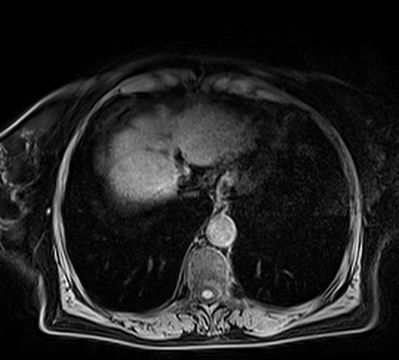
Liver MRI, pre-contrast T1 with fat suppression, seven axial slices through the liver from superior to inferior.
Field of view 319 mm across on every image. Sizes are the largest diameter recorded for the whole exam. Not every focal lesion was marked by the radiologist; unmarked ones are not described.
Image 1 of 7
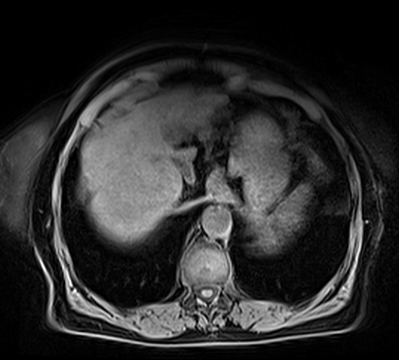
Image 2 of 7
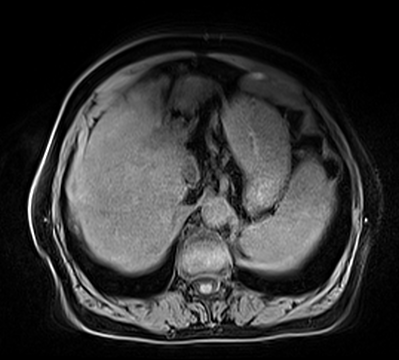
Image 3 of 7
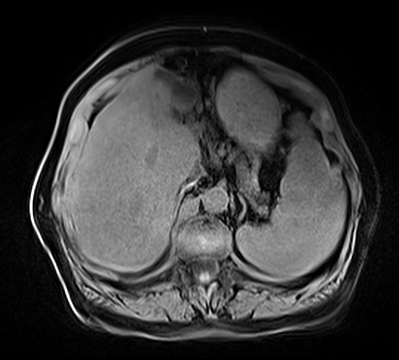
Image 4 of 7
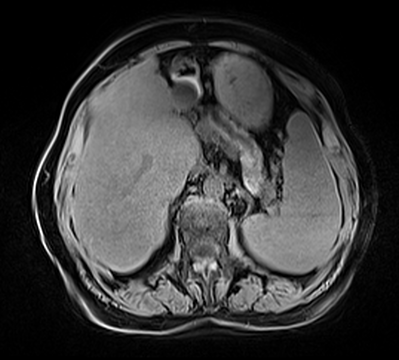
Image 5 of 7
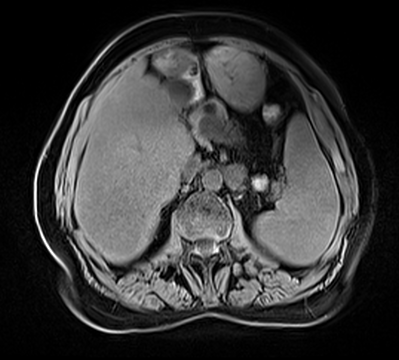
Image 6 of 7
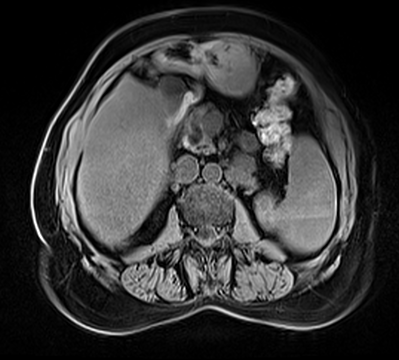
Image 7 of 7
Impression: No HCC was found on this exam. Background: cirrhosis.